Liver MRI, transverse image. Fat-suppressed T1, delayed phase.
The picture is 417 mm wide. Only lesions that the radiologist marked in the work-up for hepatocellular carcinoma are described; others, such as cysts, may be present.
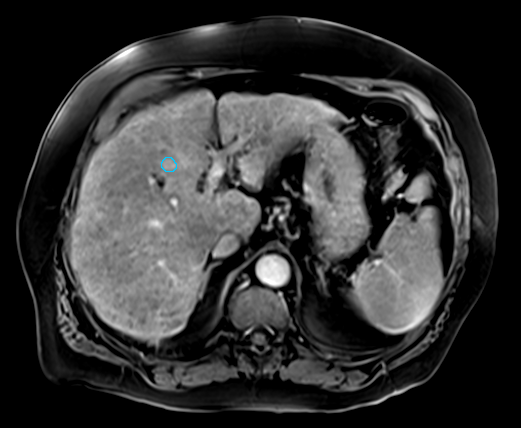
Description: A 15 mm segment 4 lesion is seen. It is brighter than the liver in the delayed phase and shows no capsule. This slice passes off its center. The radiologist also recorded washout in the delayed phase, which is hard to see on this image.
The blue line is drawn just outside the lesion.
Conclusion: Reading of the full exam: LI-RADS category LR-4 (probably HCC). Recorded as a presumed dysplastic nodule; not diagnosed as HCC.